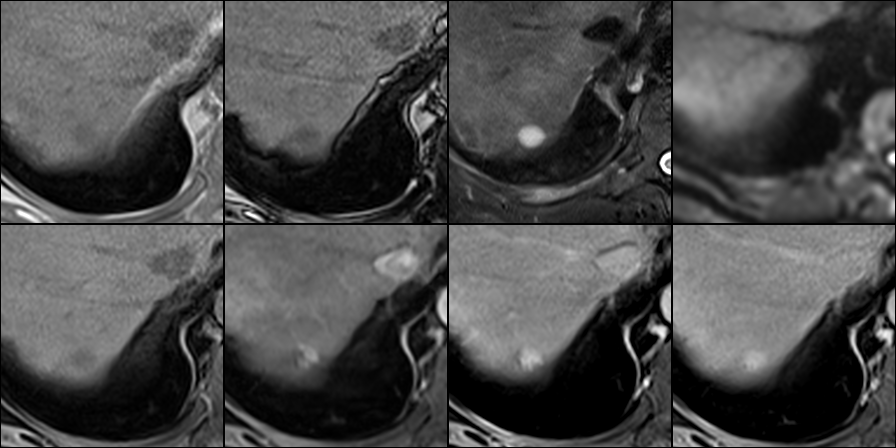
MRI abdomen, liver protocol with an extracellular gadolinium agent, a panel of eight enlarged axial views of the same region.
Tiles from left to right. Upper row: in-phase T1; opposed-phase T1; fat-suppressed T2; high-b DWI. Lower row: pre-contrast T1; arterial phase; portal venous phase; delayed phase.
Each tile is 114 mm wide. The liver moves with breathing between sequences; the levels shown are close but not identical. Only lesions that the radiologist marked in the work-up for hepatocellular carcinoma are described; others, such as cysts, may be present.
FINDINGS: A nodule of 15 mm in segment 7 is seen. It is markedly hyperintense on T2. It is hypointense on pre-contrast T1. It is brighter than the liver in the arterial phase. It stays brighter than the liver in the portal venous phase (no washout) and shows no capsule. It stays brighter than the liver in the delayed phase (no washout).
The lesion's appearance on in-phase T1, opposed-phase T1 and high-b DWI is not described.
Summary: Nodule of 15 mm in segment 7. LR-2 (probably benign). Final label: hemangioma.